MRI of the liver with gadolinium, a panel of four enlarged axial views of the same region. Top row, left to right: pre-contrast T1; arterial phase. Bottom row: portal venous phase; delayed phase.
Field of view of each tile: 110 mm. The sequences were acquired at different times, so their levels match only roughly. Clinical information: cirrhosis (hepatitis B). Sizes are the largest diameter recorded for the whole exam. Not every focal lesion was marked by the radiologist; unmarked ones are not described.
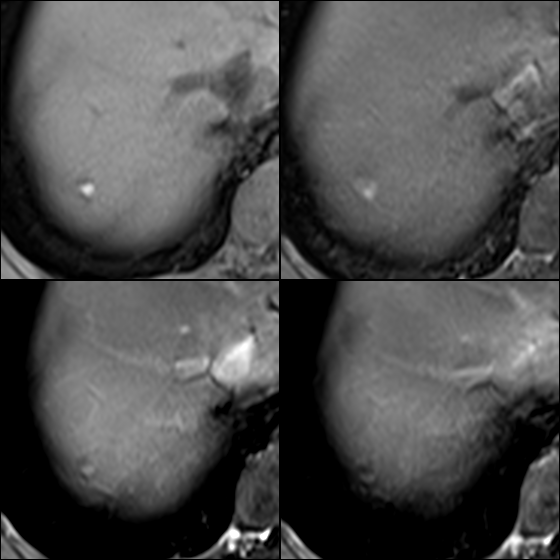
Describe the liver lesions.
This image shows a 10 mm segment VII lesion. It is brighter than the liver on pre-contrast T1. It is hyperintense in the arterial phase. It shows washout in the portal venous phase and shows no capsule. It is darker than the liver in the delayed phase (washout).
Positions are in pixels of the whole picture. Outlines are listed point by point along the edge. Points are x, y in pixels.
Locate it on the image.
On the portal venous phase tile, the outline of the lesion runs through 81,460 86,460 96,470 93,477 86,477 79,470.
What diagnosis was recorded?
Lesion of 10 mm in segment VII. Major features: arterial phase hyperenhancement and washout. Further features on the exam: blood products in the lesion. LI-RADS category LR-5 (definitely HCC). Diagnosed as hepatocellular carcinoma on imaging.